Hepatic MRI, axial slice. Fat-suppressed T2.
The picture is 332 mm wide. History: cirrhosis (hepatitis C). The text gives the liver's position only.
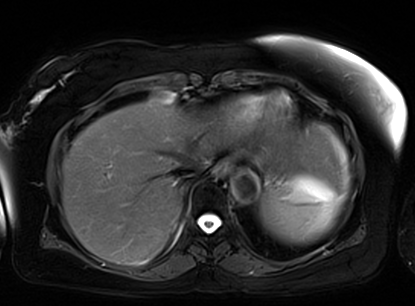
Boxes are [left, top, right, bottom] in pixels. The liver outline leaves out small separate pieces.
The liver lies within [64, 106, 340, 262].